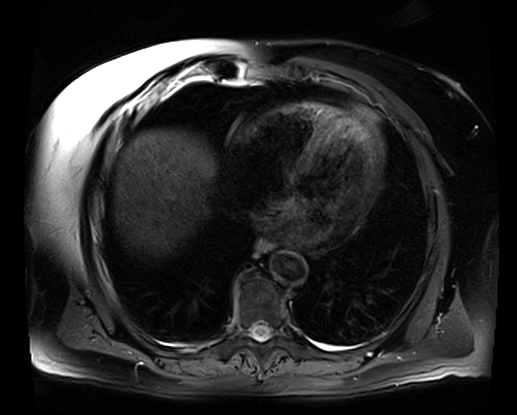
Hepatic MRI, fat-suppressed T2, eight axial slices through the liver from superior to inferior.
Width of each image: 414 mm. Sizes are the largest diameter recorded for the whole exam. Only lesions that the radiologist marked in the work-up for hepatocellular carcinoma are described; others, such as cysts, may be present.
1.
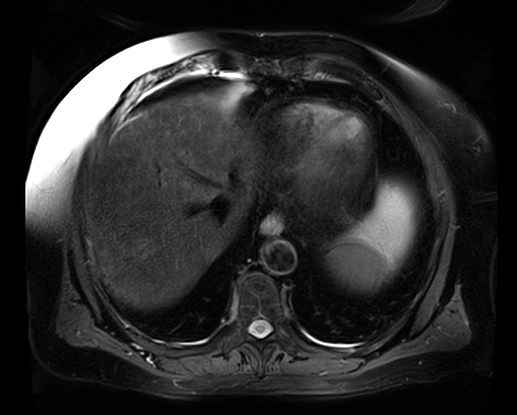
2.
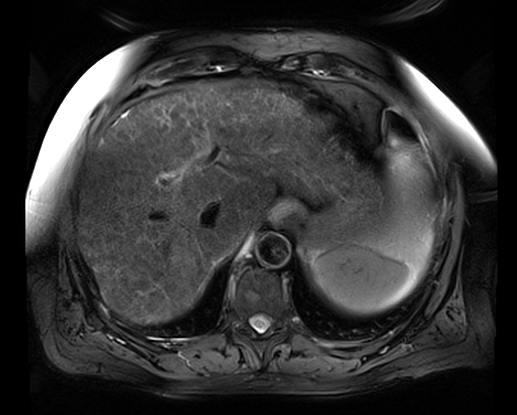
3. A 28 mm segment VII lesion is mildly hyperintense on T2.
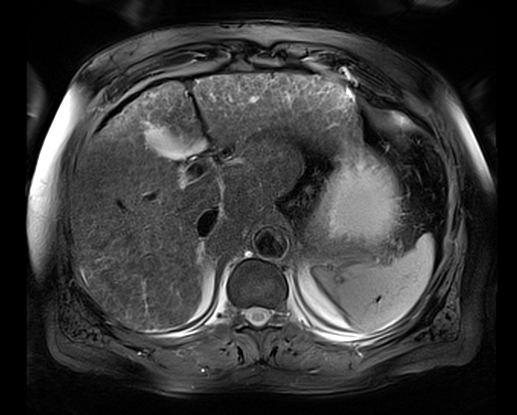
4.
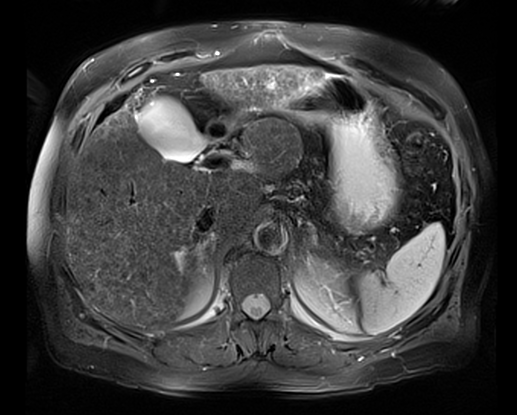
5. A 12 mm lesion in segment III has high signal on T2.
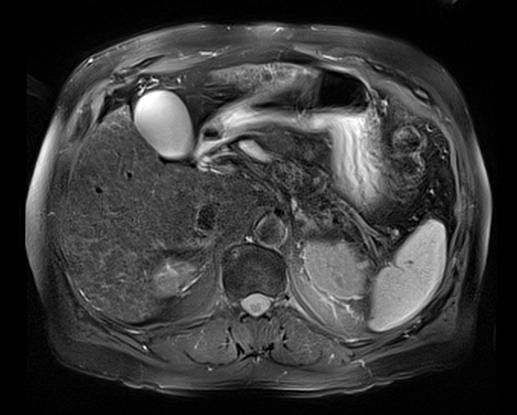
6. A 12 mm lesion in segment VI is mildly hyperintense on T2.
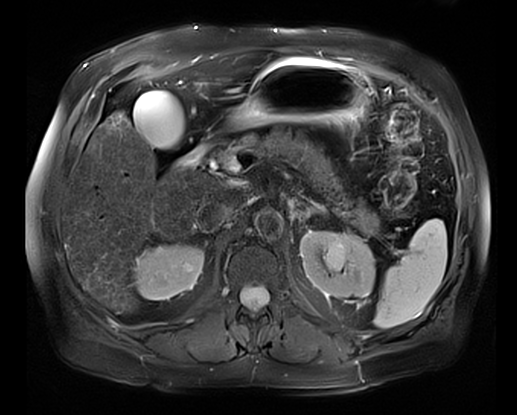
7.
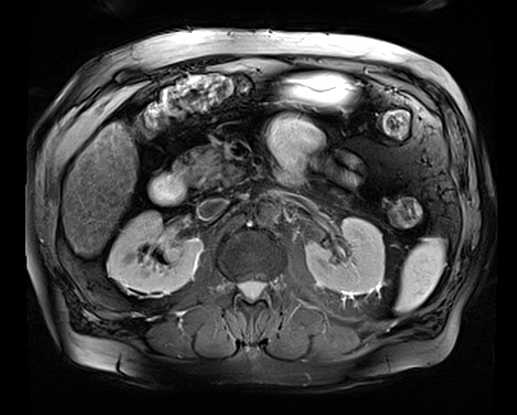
8.
FINDINGS: The lesion of 19 mm in segment VIII cannot be told from the liver on T2. The lesion of 12 mm in segment VII is not visible on T2.
IMPRESSION: Marked on the whole exam (five): lesion of 19 mm in segment VIII, LR-4, presumed dysplastic nodule; lesion of 12 mm in segment VII, LR-3, presumed dysplastic nodule; 12 mm lesion in segment VI, LR-5, HCC by imaging; lesion of 12 mm in segment III, LR-5, HCC by imaging; lesion of 28 mm in segment VII, LR-5, biopsy-proven HCC. Recorded pattern: multiple tumors; Barcelona criteria: beyond early stage. Known cirrhosis. The radiologist recorded extensive cirrhotic distortion and varices as a sign of portal hypertension.